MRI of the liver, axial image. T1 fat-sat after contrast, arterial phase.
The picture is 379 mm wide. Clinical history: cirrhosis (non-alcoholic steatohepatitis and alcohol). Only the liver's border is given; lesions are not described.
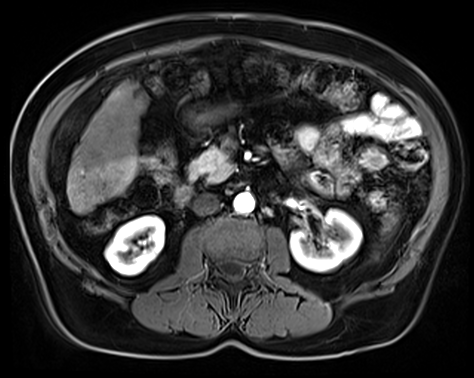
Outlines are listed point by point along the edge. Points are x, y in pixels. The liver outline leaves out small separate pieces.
The outline of the liver runs through 126,83 136,85 135,88 129,92 130,96 133,96 136,99 143,94 145,99 145,106 135,116 134,121 134,133 132,135 131,145 131,176 126,183 124,183 108,198 98,199 85,212 77,212 75,211 74,205 71,201 71,173 74,151 83,142 83,138 88,133 96,114 108,104 108,102 117,93 117,90.